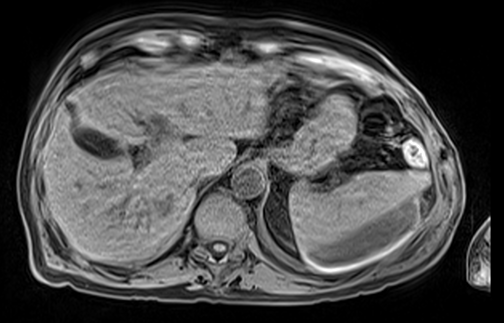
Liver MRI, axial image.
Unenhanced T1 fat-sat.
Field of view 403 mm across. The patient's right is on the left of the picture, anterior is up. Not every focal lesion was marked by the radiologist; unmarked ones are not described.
A 35 mm observation in segment 7 is seen. It is darker than the liver on pre-contrast T1. It is cut away from its widest part here.
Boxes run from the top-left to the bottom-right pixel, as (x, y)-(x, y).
The observation lies within (154, 199)-(184, 227). On the whole exam it was read as LR-5, definitely HCC. Biopsy showed well differentiated hepatocellular carcinoma.